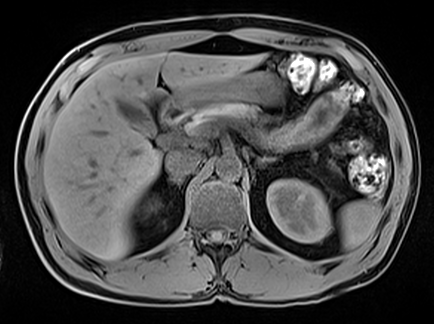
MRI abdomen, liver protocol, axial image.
Unenhanced T1 fat-sat.
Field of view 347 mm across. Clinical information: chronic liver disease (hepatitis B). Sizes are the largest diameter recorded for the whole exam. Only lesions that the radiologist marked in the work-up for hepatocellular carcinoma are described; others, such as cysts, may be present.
No hepatocellular carcinoma was diagnosed in this patient.